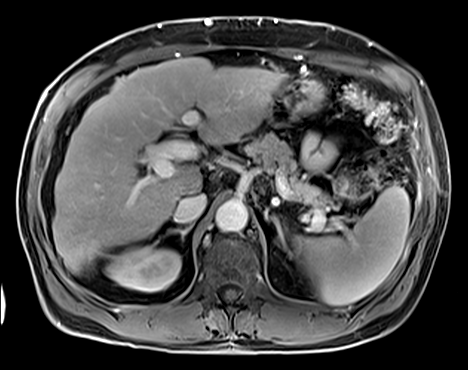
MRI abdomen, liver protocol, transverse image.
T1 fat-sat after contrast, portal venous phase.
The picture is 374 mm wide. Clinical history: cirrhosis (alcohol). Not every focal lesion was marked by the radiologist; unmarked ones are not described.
An observation of 16 mm in segment III is seen. It does not wash out in the portal venous phase and shows no capsule.
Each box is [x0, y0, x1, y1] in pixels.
Position of the observation: [203, 102, 220, 117].